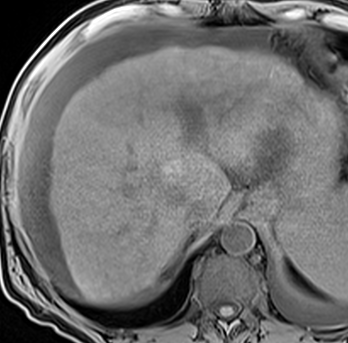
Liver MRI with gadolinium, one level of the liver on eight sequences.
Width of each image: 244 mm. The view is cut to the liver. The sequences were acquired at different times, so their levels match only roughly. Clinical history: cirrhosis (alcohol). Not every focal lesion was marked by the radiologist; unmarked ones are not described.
1. Fat-suppressed T1 before contrast. A nodule of 24 mm in segment 8 is hyperintense on pre-contrast T1.
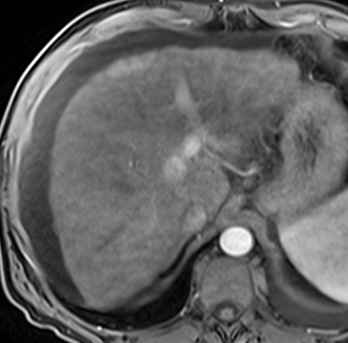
2. Arterial phase, first of three in one breath-hold.
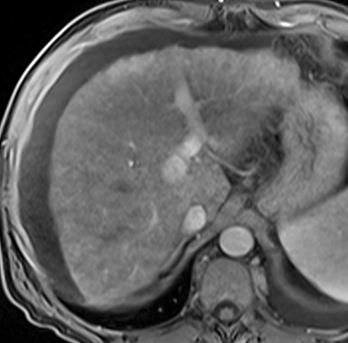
3. Arterial phase, second of three in one breath-hold.
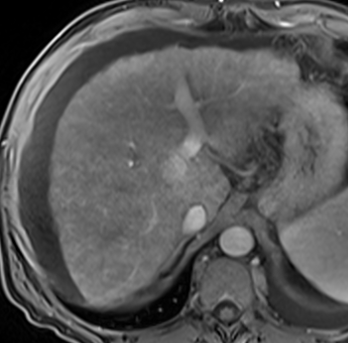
4. Third of three arterial acquisitions. The 24 mm nodule in segment 8 is hyperintense in the arterial phase.
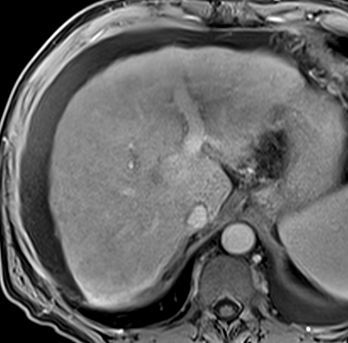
5. Portal venous phase T1 with fat suppression. The 24 mm nodule in segment 8 has nearly the same signal as the liver in the portal venous phase.
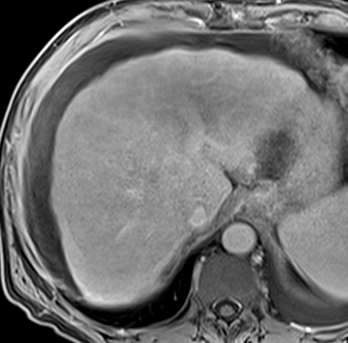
6. T1 fat-sat after contrast, delayed phase. The 24 mm nodule in segment 8 has nearly the same signal as the liver in the delayed phase and is bordered by an enhancing capsule.
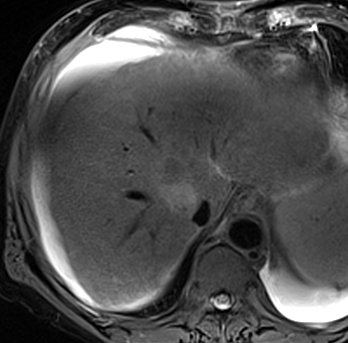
7. Fat-suppressed T2. The 24 mm nodule in segment 8 is hypointense on T2.
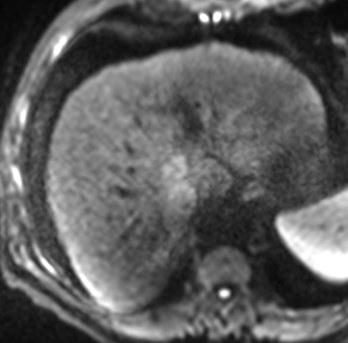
8. DWI at high b-value (b = 800). The 24 mm nodule in segment 8 is hyperintense on high b-value diffusion.
The radiologist also recorded washout, which is at most subtle on these images. LR-5 (definitely HCC). Biopsy showed hepatocellular carcinoma. Another marked finding is a 28 mm segment 8 nodule (LR-5, biopsy-proven HCC).